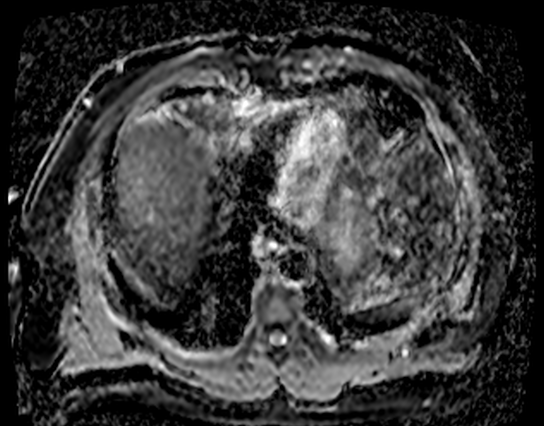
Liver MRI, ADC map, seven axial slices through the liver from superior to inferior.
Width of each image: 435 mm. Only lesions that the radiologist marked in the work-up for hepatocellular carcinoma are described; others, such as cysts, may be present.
(1/7)
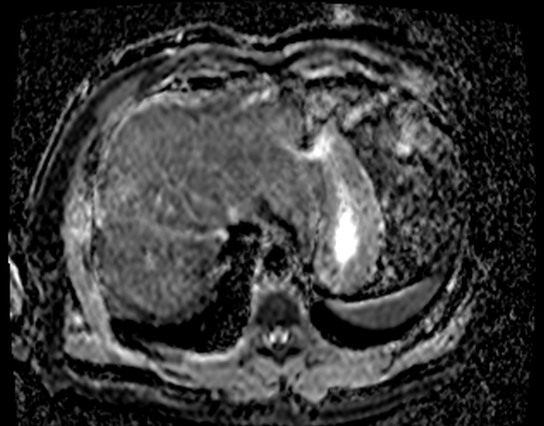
(2/7)
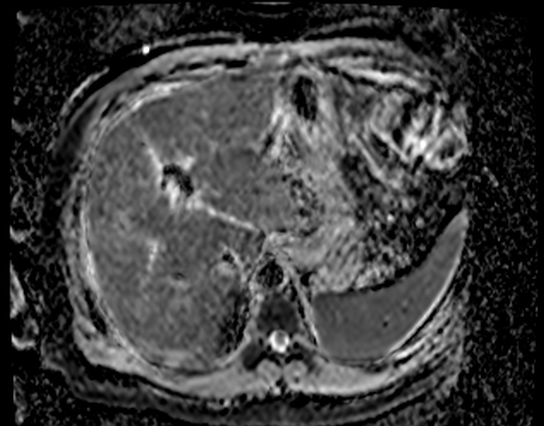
(3/7)
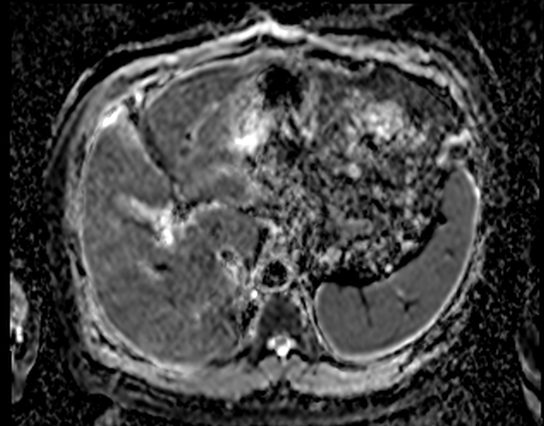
(4/7)
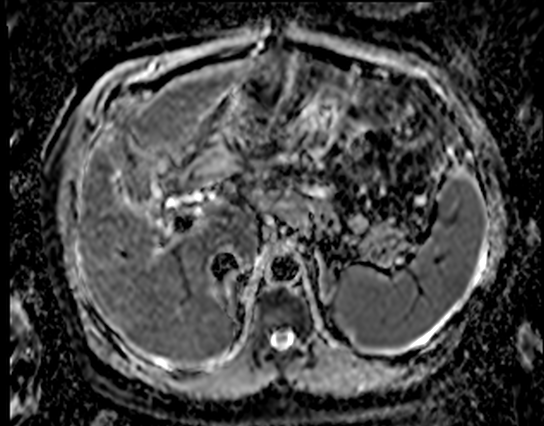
(5/7)
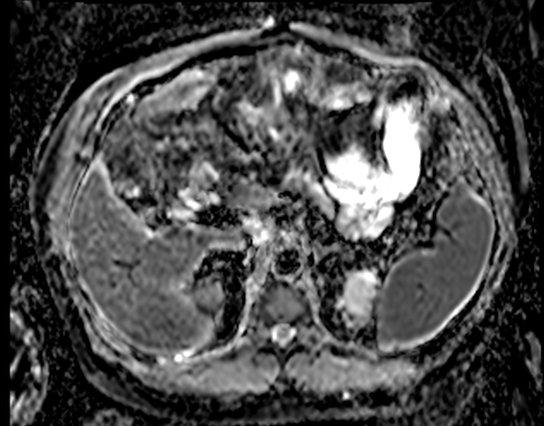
(6/7)
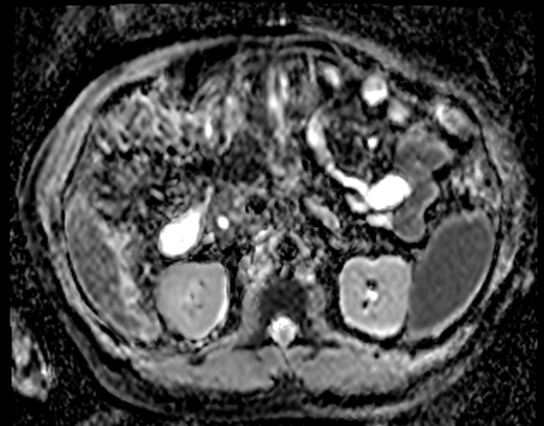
(7/7)
- Impression: No hepatocellular carcinoma was diagnosed in this patient. Background: cirrhosis.